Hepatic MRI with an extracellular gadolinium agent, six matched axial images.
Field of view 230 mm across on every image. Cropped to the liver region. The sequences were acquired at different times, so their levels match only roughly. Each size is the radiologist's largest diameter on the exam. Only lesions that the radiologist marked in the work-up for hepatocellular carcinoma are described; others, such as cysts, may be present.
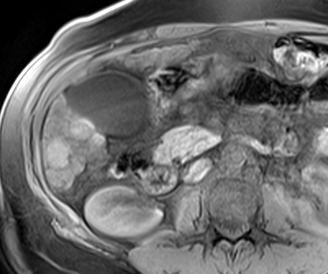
Image 1: Unenhanced T1 fat-sat. A 21 mm lesion in segment 6 has high signal on pre-contrast T1.
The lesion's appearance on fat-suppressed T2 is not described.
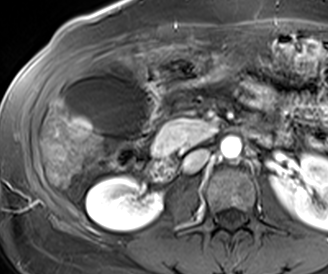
Image 2: Fat-suppressed T1, arterial phase. The 21 mm lesion in segment 6 can be seen in the arterial phase.
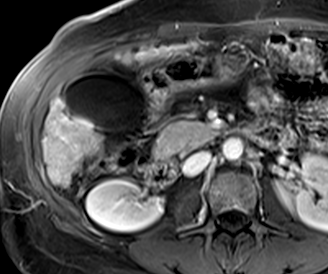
Image 3: Fat-suppressed T1, portal venous phase. The 21 mm lesion in segment 6 is not visible in the portal venous phase.
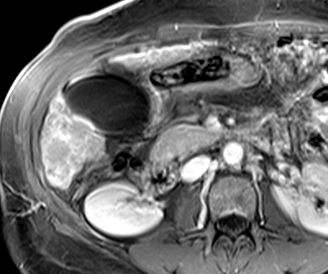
Image 4: Fat-suppressed T1, delayed phase. The 21 mm lesion in segment 6 washes out in the delayed phase.
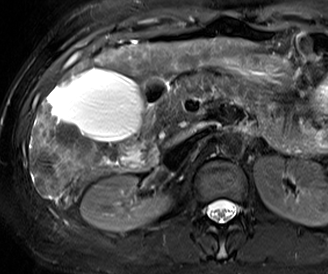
Image 5: T2 fat-sat.
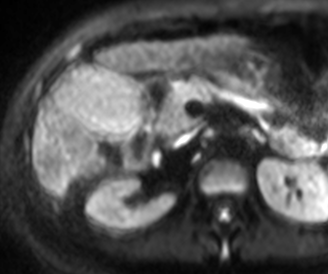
Image 6: Diffusion-weighted, high b-value (b = 600 s/mm²). The 21 mm lesion in segment 6 cannot be told from the liver on high b-value diffusion.
LI-RADS category LR-5 (definitely HCC). HCC by imaging criteria. A further 18 mm segment 6 lesion is also in view (LR-5, HCC by imaging).